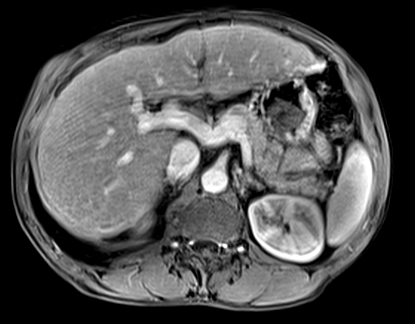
Hepatic MRI, transverse image.
T1 fat-sat after contrast, portal venous phase.
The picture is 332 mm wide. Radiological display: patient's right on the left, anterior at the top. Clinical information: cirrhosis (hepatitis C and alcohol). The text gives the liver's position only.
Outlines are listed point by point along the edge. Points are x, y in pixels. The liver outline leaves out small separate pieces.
Liver outline: 209,29 254,29 264,32 272,37 304,47 322,64 308,70 291,70 275,74 221,96 214,95 209,89 205,89 196,95 168,93 159,99 145,99 140,95 133,95 128,99 128,111 135,121 136,137 174,135 165,154 165,163 159,185 144,208 121,226 111,230 92,230 83,229 74,224 50,197 44,185 41,170 41,148 52,120 53,111 61,97 83,75 121,54 147,48 165,47 193,32 199,32 201,35 201,55 196,62 196,69 198,82 202,84 206,80 207,68 208,46 205,32.